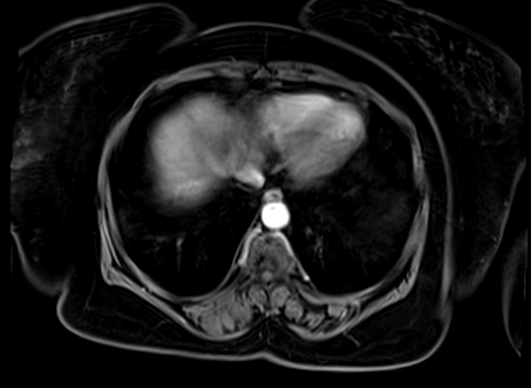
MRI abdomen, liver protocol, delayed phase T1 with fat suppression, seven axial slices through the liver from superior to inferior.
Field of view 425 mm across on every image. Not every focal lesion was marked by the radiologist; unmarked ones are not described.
(1/7)
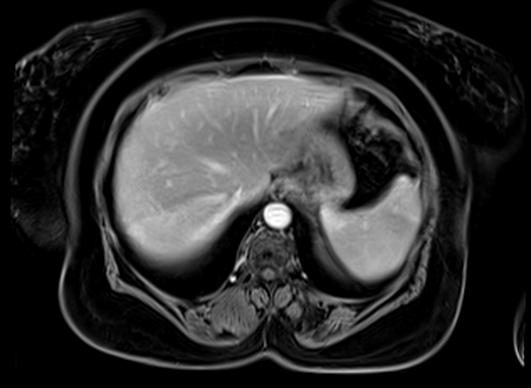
(2/7)
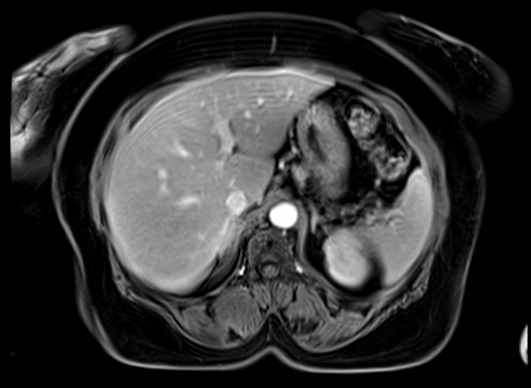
(3/7)
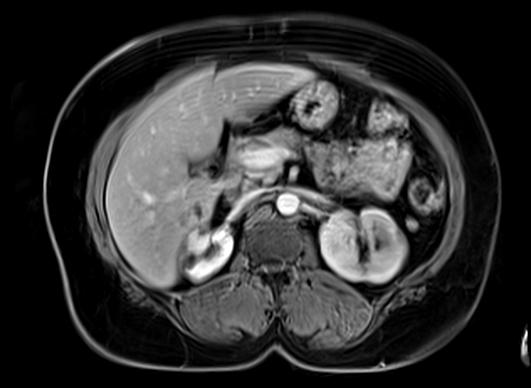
(4/7) An observation of 30 mm in segment VII shows washout in the delayed phase.
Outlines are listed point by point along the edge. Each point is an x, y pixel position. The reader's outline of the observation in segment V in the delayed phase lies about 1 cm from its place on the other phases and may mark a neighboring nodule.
Outline of the observation in segment VII: 195,200 204,202 209,209 209,214 205,221 194,224 187,229 183,229 178,222 178,212 185,203.
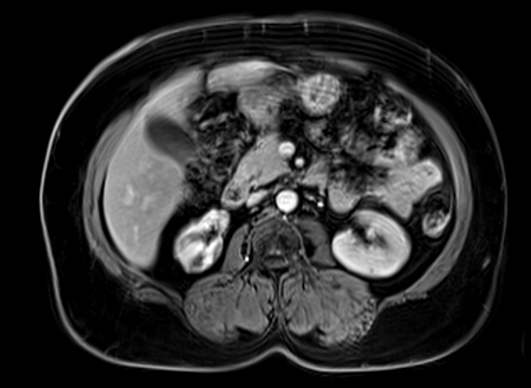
(5/7) An 18 mm segment V observation has nearly the same signal as the liver in the delayed phase. Outline of the observation in segment V: 170,165 172,165 177,170 177,175 171,175 167,171 167,168.
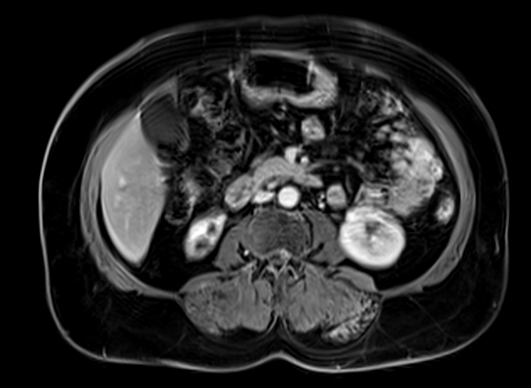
(6/7)
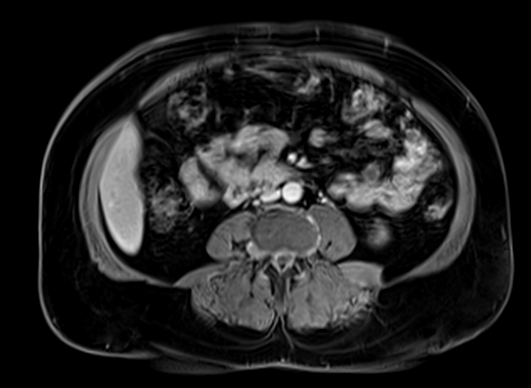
(7/7)
Two lesions marked on this exam: observation of 18 mm in segment V, LR-5, HCC by imaging; 30 mm observation in segment VII, LR-5, biopsy-proven HCC. Multiple tumors, early stage by the Barcelona criteria. Known cirrhosis. Background liver as recorded for the exam: no cirrhotic distortion.